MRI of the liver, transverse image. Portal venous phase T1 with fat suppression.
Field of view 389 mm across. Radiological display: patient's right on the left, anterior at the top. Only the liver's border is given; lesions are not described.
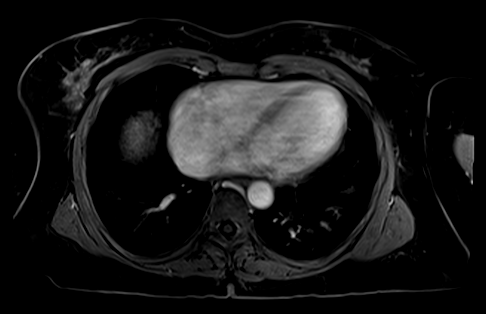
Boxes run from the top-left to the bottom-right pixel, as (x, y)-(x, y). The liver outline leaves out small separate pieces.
Bounding box of the liver: (123, 112)-(159, 159).